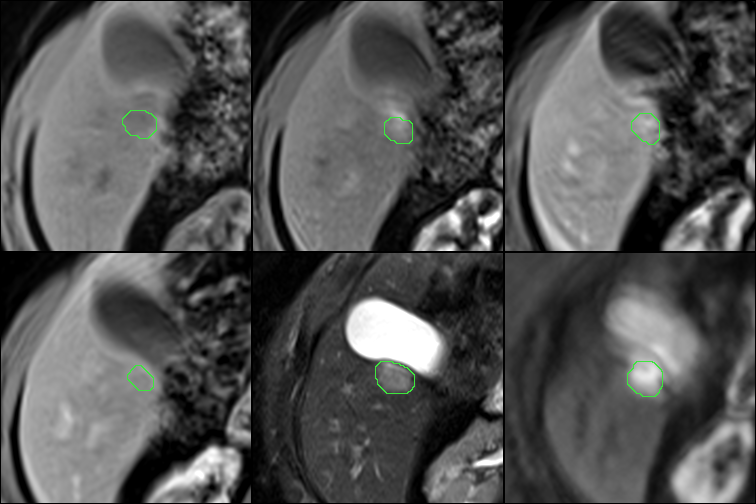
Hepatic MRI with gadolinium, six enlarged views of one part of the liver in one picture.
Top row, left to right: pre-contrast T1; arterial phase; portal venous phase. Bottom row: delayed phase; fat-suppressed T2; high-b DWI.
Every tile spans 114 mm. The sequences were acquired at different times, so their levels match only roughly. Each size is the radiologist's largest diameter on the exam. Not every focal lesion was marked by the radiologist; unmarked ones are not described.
{"findings": "There is an 18 mm lesion in segment V. It is darker than the liver on pre-contrast T1. It shows arterial phase hyperenhancement. It remains hyperintense to the liver in the portal venous phase without washout and has no enhancing capsule. It is about isointense to the liver in the delayed phase. It is mildly hyperintense on T2. It is much brighter than the liver on high b-value diffusion.",
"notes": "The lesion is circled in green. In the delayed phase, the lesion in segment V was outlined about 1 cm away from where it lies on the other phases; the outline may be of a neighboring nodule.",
"impression": "Lesion of 18 mm in segment V. Major LI-RADS features recorded: arterial phase hyperenhancement and washout. LR-5, definitely HCC. HCC by imaging criteria."}